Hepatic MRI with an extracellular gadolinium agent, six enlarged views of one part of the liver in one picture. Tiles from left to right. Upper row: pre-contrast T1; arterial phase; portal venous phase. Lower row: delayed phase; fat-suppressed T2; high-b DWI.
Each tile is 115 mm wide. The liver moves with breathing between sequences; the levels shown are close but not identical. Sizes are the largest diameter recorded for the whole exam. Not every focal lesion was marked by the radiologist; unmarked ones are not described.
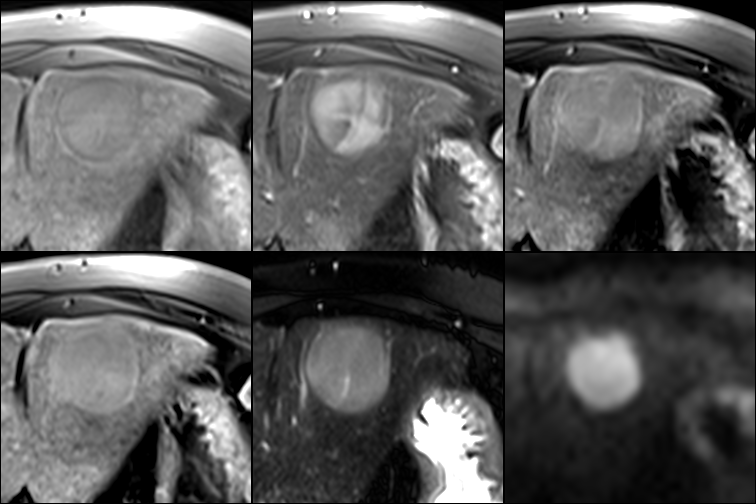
There is a 42 mm lesion in segment 3. It has nearly the same signal as the liver on pre-contrast T1. It shows arterial phase hyperenhancement. It is brighter than the liver in the portal venous phase. It is brighter than the liver in the delayed phase. It has high signal on T2. It is much brighter than the liver on high b-value diffusion. The radiologist also recorded an enhancing capsule. Washout was recorded for this lesion but is not obvious on these views. LR-5, definitely HCC. Diagnosed as hepatocellular carcinoma on imaging.